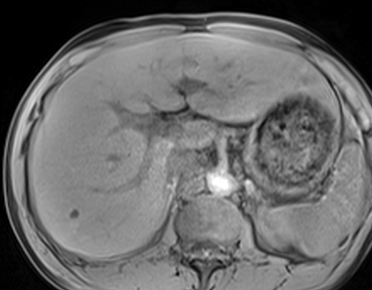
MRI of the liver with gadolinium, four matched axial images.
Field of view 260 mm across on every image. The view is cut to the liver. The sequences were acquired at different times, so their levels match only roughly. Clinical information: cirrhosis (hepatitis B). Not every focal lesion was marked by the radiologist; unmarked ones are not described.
(1/4) Unenhanced T1 fat-sat. A lesion of 12 mm in segment 2 has low signal on pre-contrast T1.
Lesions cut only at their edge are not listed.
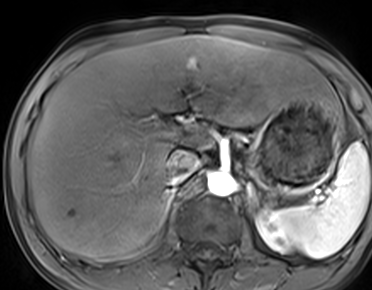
(2/4) T1 fat-sat after contrast, arterial phase. The lesion is hyperenhancing in the arterial phase.
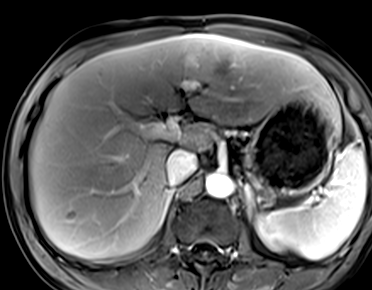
(3/4) Portal venous phase T1 with fat suppression. The lesion is brighter than the liver in the portal venous phase and shows no capsule.
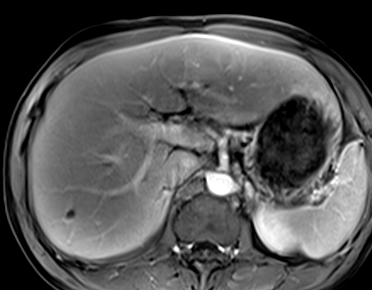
(4/4) T1 fat-sat after contrast, delayed phase. The lesion has nearly the same signal as the liver in the delayed phase.
- Findings: Washout was recorded for this lesion and is subtle at most on these images.
- Impression: 12 mm lesion in segment 2. Major features: arterial phase hyperenhancement and washout. LI-RADS category LR-5 (definitely HCC). HCC by imaging criteria.